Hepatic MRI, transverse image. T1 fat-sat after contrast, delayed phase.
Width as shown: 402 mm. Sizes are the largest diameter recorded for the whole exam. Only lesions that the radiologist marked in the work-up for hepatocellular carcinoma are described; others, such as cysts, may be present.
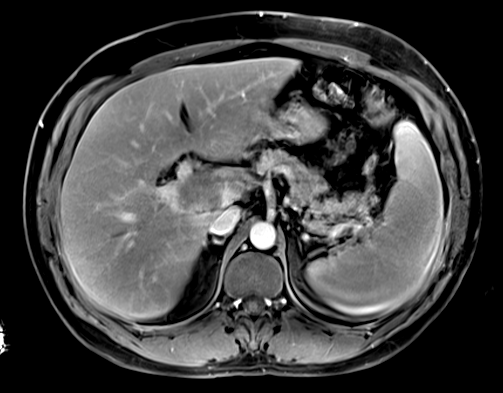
{"findings": "A 70 mm segment I mass is seen. It washes out in the delayed phase. The radiologist also recorded an enhancing capsule in the delayed phase.",
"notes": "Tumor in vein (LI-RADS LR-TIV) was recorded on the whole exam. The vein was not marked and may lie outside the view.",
"impression": "Recorded diagnosis: HCC."}